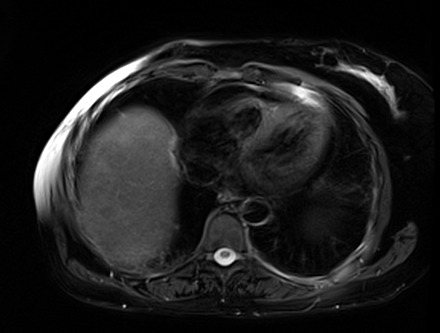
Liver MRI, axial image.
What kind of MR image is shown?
T2 with fat suppression.
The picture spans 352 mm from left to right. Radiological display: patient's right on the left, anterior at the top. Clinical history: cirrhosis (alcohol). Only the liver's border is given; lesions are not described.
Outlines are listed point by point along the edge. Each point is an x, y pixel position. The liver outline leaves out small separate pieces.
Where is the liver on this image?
The outline of the liver runs through (133, 109) (149, 109) (158, 112) (172, 132) (172, 158) (176, 164) (176, 223) (173, 234) (153, 257) (141, 264) (126, 266) (118, 263) (107, 254) (107, 252) (98, 245) (90, 233) (87, 226) (87, 209) (83, 201) (83, 185) (89, 153) (96, 137) (101, 130) (109, 127) (121, 115).